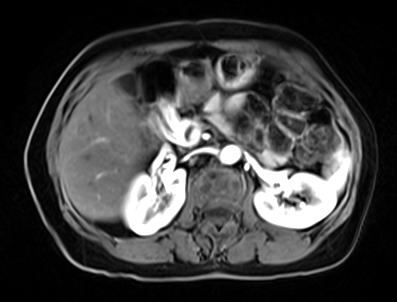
MRI of the liver, transverse image.
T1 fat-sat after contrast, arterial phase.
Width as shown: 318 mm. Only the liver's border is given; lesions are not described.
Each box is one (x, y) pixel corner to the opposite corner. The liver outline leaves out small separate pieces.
The liver lies within (62, 65) to (149, 219).